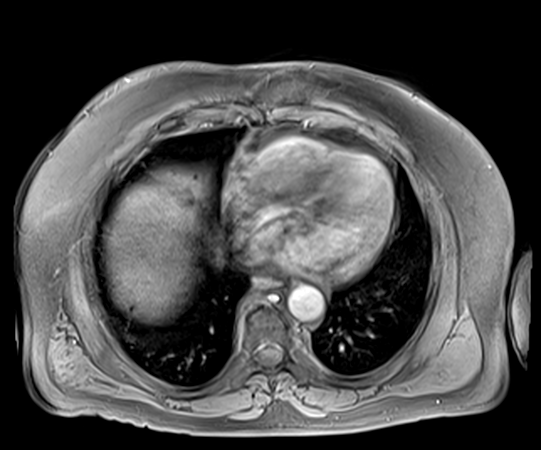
Liver MRI, T1 fat-sat after contrast, portal venous phase, series of seven axial images through the liver, cranial to caudal.
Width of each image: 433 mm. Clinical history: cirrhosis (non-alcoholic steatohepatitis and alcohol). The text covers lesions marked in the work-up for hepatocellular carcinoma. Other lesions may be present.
1.
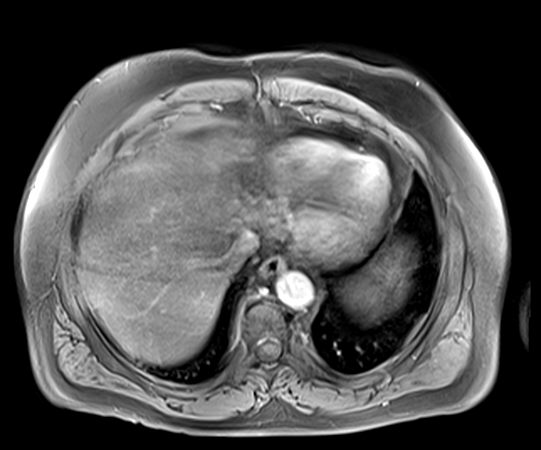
2.
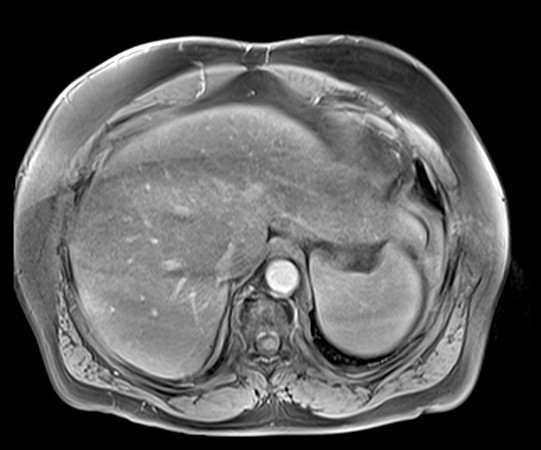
3.
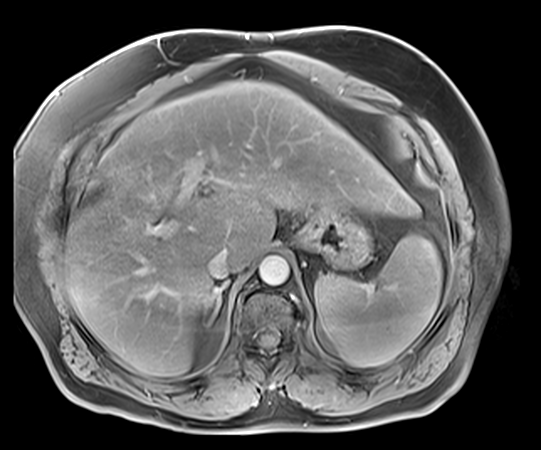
4.
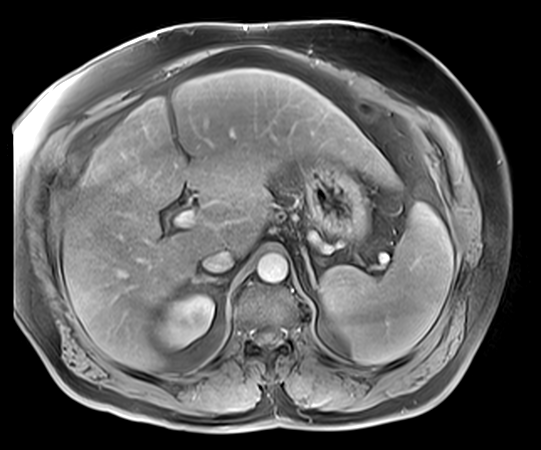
5.
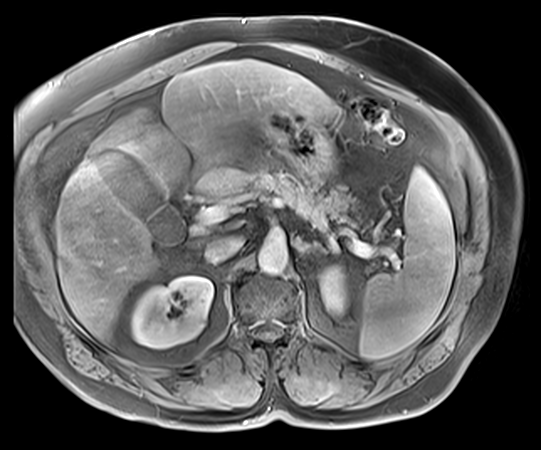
6.
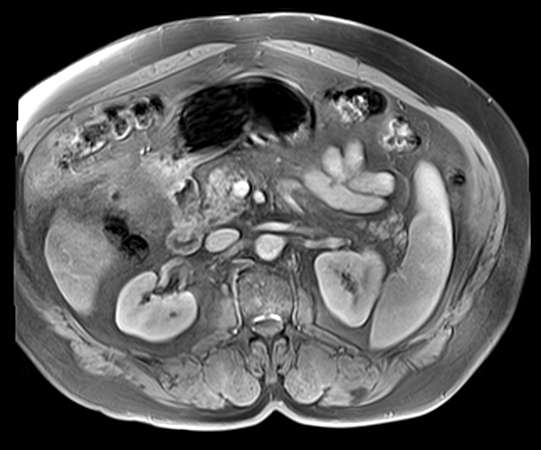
7.
{"impression": "No HCC was found on this exam."}